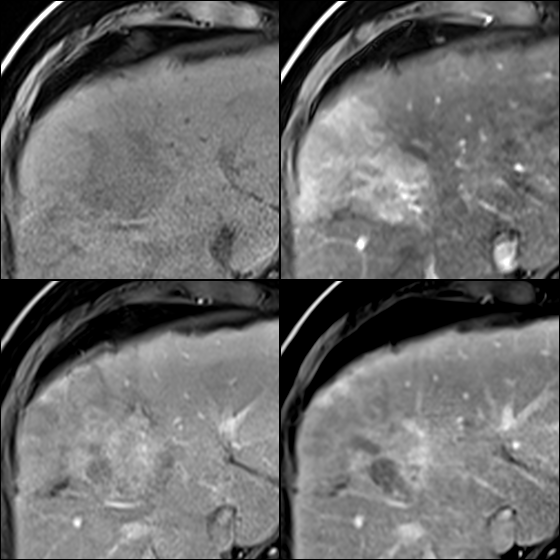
Hepatic MRI with an extracellular gadolinium agent, four enlarged views of one part of the liver in one picture.
Tiles from left to right. Upper row: pre-contrast T1; arterial phase. Lower row: portal venous phase; delayed phase.
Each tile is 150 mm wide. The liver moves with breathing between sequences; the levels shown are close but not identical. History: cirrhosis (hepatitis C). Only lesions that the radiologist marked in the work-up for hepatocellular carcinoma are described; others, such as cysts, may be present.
Reading: There is an observation of 7.0 cm in segment VIII. It is darker than the liver on pre-contrast T1. It enhances more than the liver in the arterial phase. It has nearly the same signal as the liver in the portal venous phase. It is darker than the liver in the delayed phase (washout) and has an enhancing capsule.
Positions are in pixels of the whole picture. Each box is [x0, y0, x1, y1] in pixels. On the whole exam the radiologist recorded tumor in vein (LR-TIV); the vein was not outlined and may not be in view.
On the pre-contrast T1 tile, the observation lies within [84, 128, 170, 213].
Conclusion: 7.0 cm segment VIII observation. Also recorded: mosaic architecture, blood products in the lesion and necrosis. Recorded diagnosis: HCC.